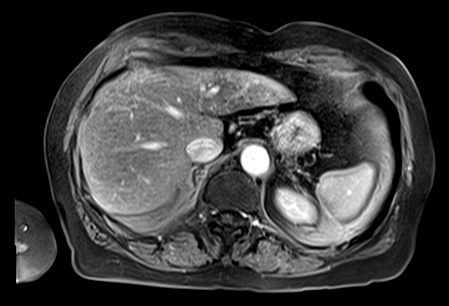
MRI abdomen, liver protocol, axial slice.
Fat-suppressed T1, portal venous phase.
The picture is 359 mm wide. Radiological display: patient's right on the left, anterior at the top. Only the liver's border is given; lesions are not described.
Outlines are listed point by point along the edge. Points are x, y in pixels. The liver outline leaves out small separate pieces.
The outline of the liver runs through (127, 68) (214, 68) (221, 71) (246, 72) (248, 74) (270, 78) (277, 84) (287, 88) (294, 95) (294, 101) (284, 105) (269, 105) (267, 107) (257, 108) (255, 110) (245, 111) (239, 114) (223, 114) (221, 116) (221, 120) (227, 127) (224, 135) (226, 149) (215, 156) (205, 169) (202, 170) (202, 172) (193, 178) (182, 190) (178, 191) (164, 208) (154, 215) (110, 215) (105, 212) (95, 199) (92, 190) (81, 172) (80, 126) (84, 108) (89, 97) (103, 83) (122, 75).